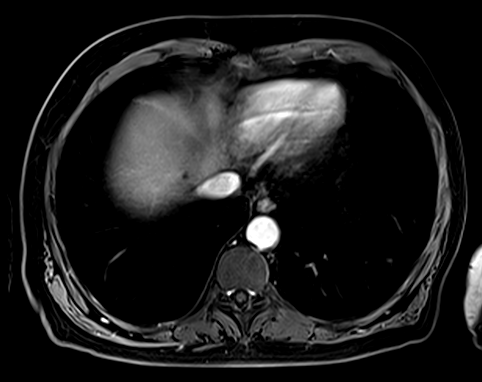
MRI of the liver, portal venous phase T1 with fat suppression, series of seven axial images through the liver, cranial to caudal.
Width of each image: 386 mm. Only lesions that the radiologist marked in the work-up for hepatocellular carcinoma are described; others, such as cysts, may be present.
(1/7)
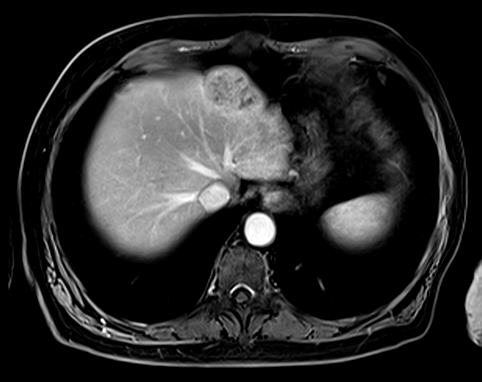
(2/7) A mass of 62 mm in segments II and III is darker than the liver in the portal venous phase (washout).
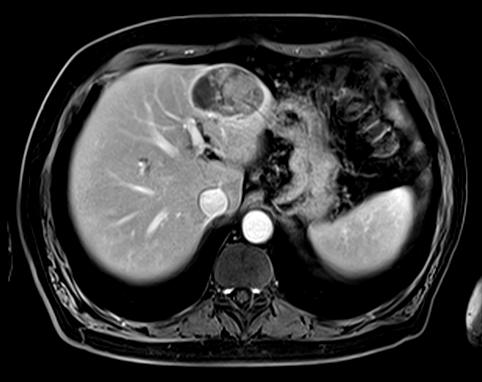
(3/7) The mass is seen again.
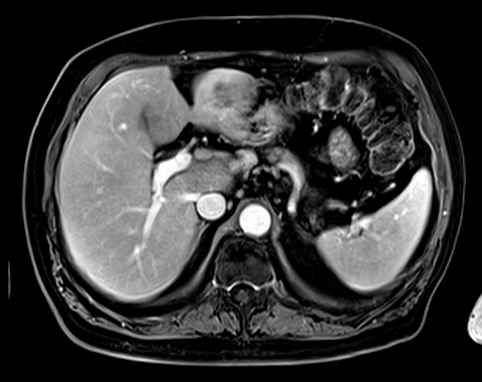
(4/7) The mass is seen again.
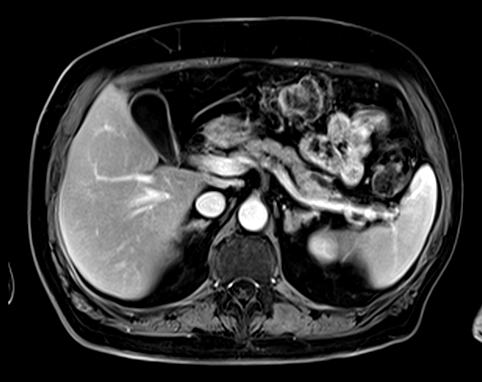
(5/7)
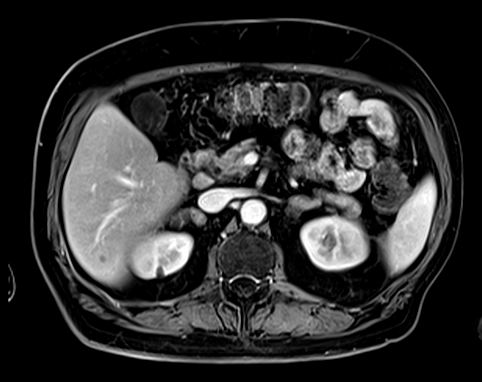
(6/7)
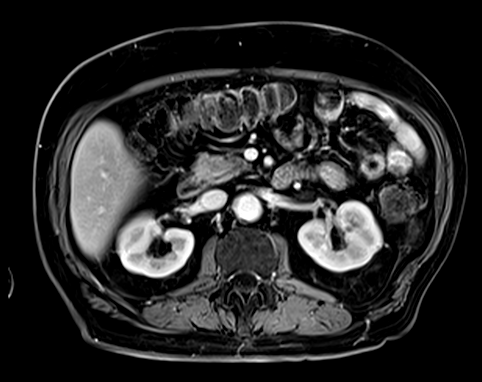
(7/7)
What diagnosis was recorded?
Marked on the whole exam (one): 62 mm mass in segments II and III, LR-5, HCC by imaging. Single tumor, early stage by the Barcelona criteria. Background: cirrhosis. The radiologist recorded mild cirrhotic distortion and varices as a sign of portal hypertension.